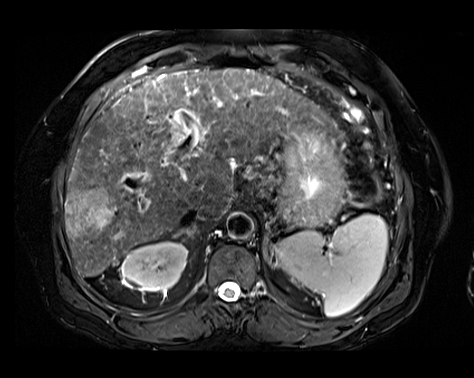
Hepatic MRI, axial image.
Fat-suppressed T2.
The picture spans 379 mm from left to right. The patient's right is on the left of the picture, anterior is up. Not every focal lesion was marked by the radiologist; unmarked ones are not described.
Description: There is a 63 mm mass in segments V, VI, VII and VIII. It is brighter than the liver on T2.
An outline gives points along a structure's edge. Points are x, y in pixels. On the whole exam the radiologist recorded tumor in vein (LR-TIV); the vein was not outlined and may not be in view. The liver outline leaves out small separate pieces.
The outline of the mass runs through (72, 188) (89, 190) (104, 188) (116, 203) (114, 224) (112, 226) (104, 227) (96, 239) (70, 237) (66, 229) (65, 200) (67, 194).
Liver outline: (209, 73) (243, 73) (271, 82) (292, 95) (315, 114) (332, 124) (339, 131) (341, 136) (319, 131) (303, 131) (285, 134) (268, 150) (250, 151) (230, 155) (227, 158) (229, 181) (228, 195) (223, 208) (219, 213) (211, 217) (203, 217) (200, 215) (196, 207) (187, 207) (176, 221) (177, 223) (175, 228) (157, 237) (137, 241) (120, 251) (108, 261) (102, 262) (92, 269) (82, 271) (76, 262) (67, 228) (67, 199) (73, 174) (101, 125) (121, 104) (138, 93) (169, 84) (179, 78).